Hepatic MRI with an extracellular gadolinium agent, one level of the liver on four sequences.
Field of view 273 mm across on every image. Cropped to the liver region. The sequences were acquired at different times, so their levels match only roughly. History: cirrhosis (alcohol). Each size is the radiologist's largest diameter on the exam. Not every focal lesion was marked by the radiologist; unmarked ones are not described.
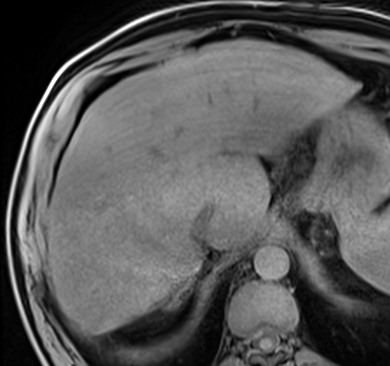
Image 1: Unenhanced T1 fat-sat.
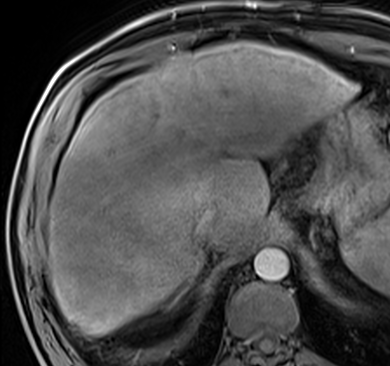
Image 2: Fat-suppressed T1, arterial phase.
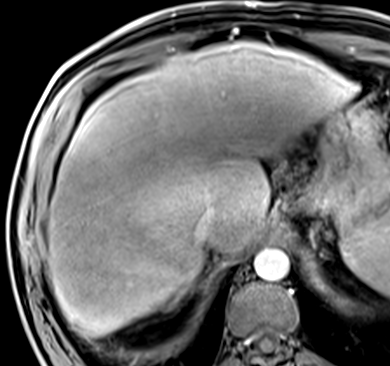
Image 3: Fat-suppressed T1, portal venous phase.
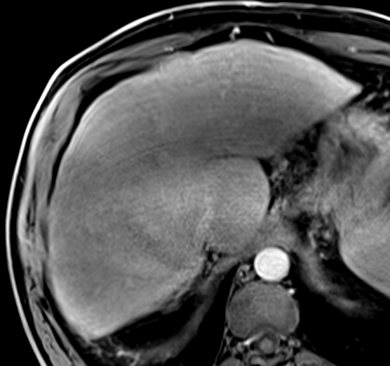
Image 4: Fat-suppressed T1, delayed phase.
No hepatocellular carcinoma was diagnosed in this patient.